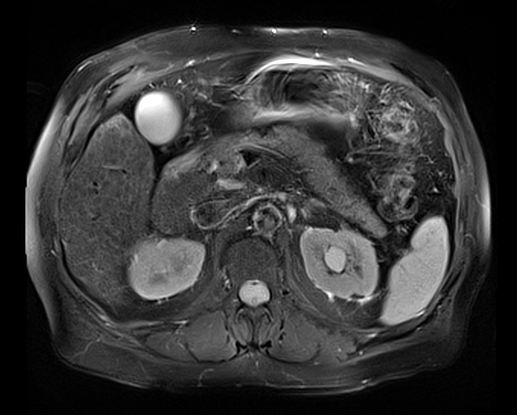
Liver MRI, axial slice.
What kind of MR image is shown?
T2 fat-sat.
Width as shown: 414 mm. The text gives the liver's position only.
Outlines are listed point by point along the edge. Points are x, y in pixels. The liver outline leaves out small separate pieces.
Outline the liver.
The outline of the liver runs through 118,116 123,116 141,138 143,145 152,160 152,180 146,191 146,208 143,215 144,228 129,244 129,246 123,250 120,256 120,285 126,296 124,304 117,304 110,298 105,298 96,293 91,281 81,275 71,265 69,261 68,243 65,238 65,212 63,210 63,194 65,192 65,187 68,185 74,171 91,145 95,133 101,127.